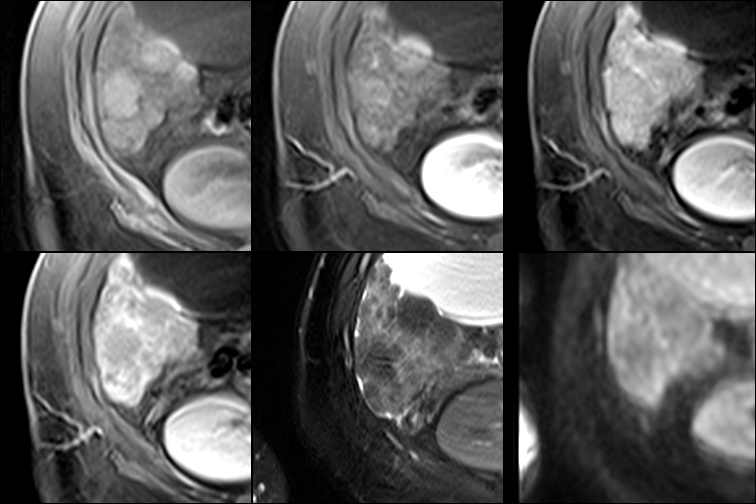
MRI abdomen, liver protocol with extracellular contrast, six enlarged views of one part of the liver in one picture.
Top row, left to right: pre-contrast T1; arterial phase; portal venous phase. Bottom row: delayed phase; fat-suppressed T2; high-b DWI.
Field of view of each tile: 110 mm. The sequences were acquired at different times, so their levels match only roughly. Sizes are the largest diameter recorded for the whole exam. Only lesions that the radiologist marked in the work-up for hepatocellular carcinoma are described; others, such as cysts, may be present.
A 21 mm nodule in segment VI is seen. It is brighter than the liver on pre-contrast T1. It can be seen in the arterial phase. It shows washout in the delayed phase. It is not visible in the portal venous phase or on high b-value diffusion.
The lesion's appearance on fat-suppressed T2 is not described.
Major features: arterial phase hyperenhancement and washout. LI-RADS LR-5. HCC by imaging criteria. A further 18 mm nodule in segment VI is also in view (LR-5, HCC by imaging).